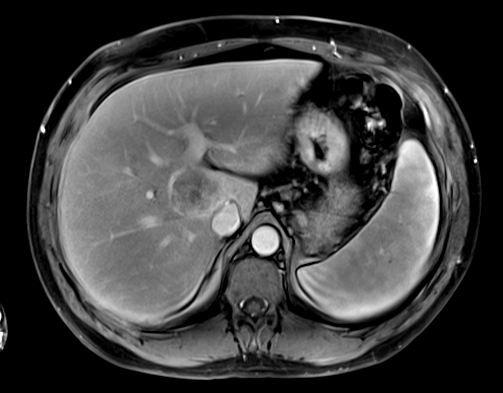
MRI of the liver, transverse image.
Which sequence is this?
T1 fat-sat after contrast, portal venous phase.
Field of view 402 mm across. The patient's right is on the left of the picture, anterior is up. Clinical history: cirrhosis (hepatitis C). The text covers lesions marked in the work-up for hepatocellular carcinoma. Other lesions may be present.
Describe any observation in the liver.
70 mm lesion in segment 1. It shows washout in the portal venous phase and is bordered by an enhancing capsule. This slice passes off its center.
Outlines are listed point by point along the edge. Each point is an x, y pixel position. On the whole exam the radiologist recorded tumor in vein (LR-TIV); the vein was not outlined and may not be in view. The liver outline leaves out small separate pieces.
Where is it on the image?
The outline of the lesion runs through 182,166 205,168 219,173 225,177 227,197 216,210 206,215 188,215 181,213 170,204 169,183 178,168.
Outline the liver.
The liver's border passes through 253,62 316,64 305,71 296,81 279,124 275,129 272,155 263,168 255,171 245,171 230,167 215,159 207,149 201,156 200,161 211,170 232,175 255,186 255,193 250,202 246,219 242,218 239,208 233,200 229,200 213,215 211,231 219,236 215,241 212,255 194,287 164,311 157,315 127,317 105,308 92,294 84,290 64,255 62,200 66,166 71,151 83,137 91,119 101,107 123,88 139,79 179,70 214,68 216,66.